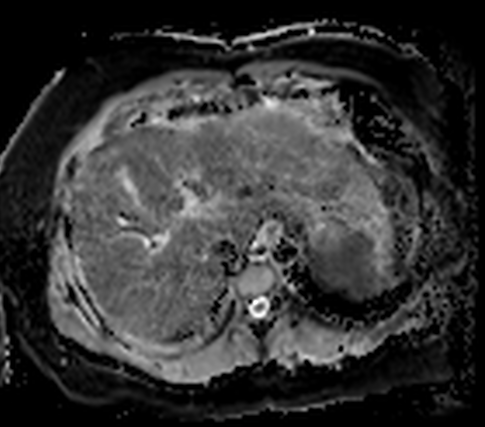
Hepatic MRI, axial image.
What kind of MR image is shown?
ADC map.
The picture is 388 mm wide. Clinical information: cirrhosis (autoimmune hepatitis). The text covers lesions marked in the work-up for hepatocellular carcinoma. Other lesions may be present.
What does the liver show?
No HCC was found on this exam.